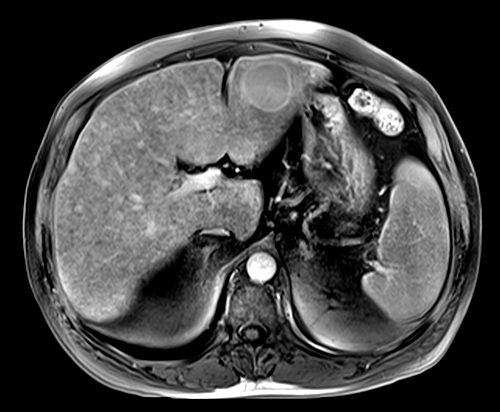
Liver MRI, axial image.
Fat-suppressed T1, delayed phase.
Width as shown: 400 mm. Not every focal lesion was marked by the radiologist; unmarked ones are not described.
This image shows a 42 mm segment 3 observation. It has nearly the same signal as the liver in the delayed phase and has an enhancing capsule. The radiologist also recorded washout in the delayed phase, which is at most subtle on this image.
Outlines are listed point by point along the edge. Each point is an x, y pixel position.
The outline of the observation runs through (262, 63) (278, 63) (284, 66) (289, 73) (289, 98) (284, 104) (274, 109) (264, 109) (254, 104) (243, 87) (243, 79) (246, 73) (254, 66) (260, 65). With all sequences, the radiologist's category is LR-5, definitely HCC. Diagnosed as hepatocellular carcinoma on imaging.